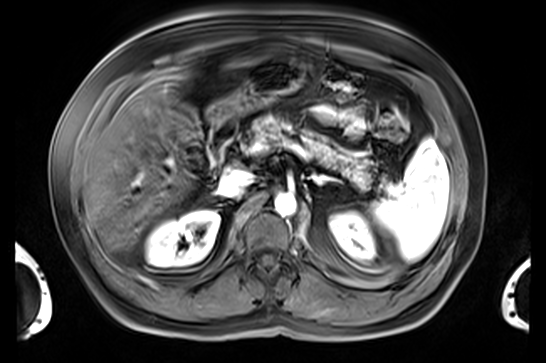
Hepatic MRI, axial slice.
T1 fat-sat after contrast, arterial phase.
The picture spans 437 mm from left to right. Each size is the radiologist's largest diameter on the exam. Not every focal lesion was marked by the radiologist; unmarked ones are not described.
IMPRESSION: No hepatocellular carcinoma was diagnosed in this patient. Background: cirrhosis.